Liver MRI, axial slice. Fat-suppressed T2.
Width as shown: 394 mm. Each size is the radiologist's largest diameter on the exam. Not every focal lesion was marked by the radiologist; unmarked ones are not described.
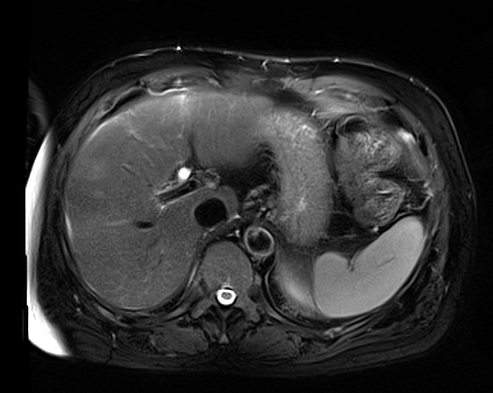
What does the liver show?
A 35 mm segment 8 observation is seen. It is mildly hyperintense on T2.
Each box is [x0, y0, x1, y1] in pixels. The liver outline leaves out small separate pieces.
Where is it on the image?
Position of the observation: [73, 156, 108, 180].
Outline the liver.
The liver lies within [65, 92, 273, 308].